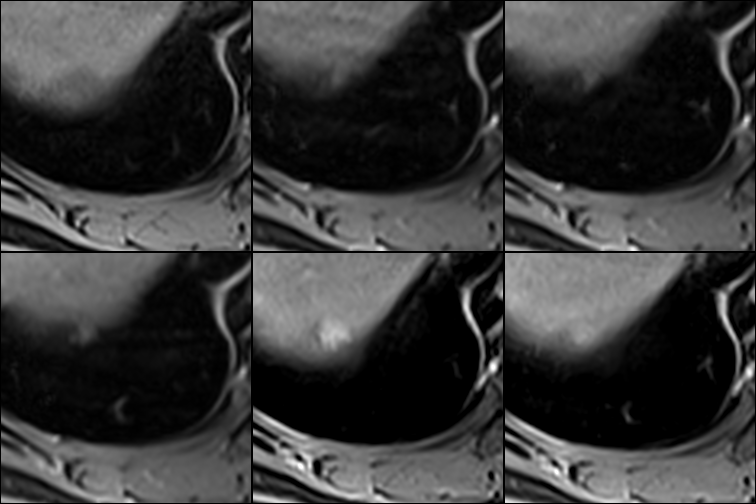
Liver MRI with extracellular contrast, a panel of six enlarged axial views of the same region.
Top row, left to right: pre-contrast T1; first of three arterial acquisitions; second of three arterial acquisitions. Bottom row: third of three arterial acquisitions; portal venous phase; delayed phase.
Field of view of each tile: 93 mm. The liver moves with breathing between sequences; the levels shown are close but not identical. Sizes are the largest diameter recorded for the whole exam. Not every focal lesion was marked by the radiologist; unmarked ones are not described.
A 1.5 cm observation in segment VII is seen. It is darker than the liver on pre-contrast T1. It is darker than the liver in the arterial phase. It stays brighter than the liver in the portal venous phase (no washout) and shows no capsule. It shows no washout in the delayed phase. LR-2 (probably benign). Recorded as a hemangioma.